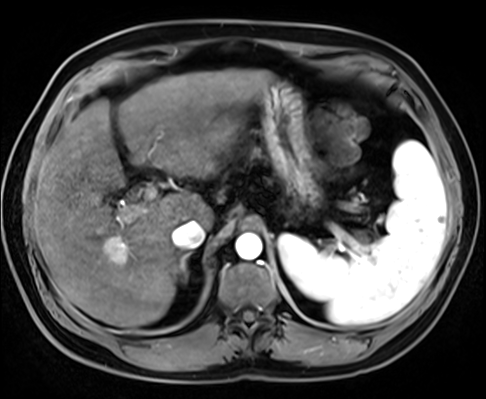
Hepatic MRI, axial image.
Fat-suppressed T1, arterial phase.
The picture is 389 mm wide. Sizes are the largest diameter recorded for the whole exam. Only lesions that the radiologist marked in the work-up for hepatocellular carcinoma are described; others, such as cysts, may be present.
- Findings: This image shows a 29 mm segment VII nodule. It enhances more than the liver in the arterial phase.